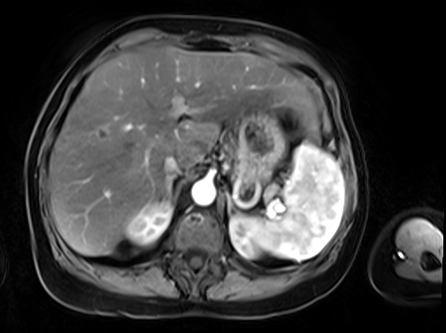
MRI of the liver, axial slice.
T1 fat-sat after contrast, arterial phase.
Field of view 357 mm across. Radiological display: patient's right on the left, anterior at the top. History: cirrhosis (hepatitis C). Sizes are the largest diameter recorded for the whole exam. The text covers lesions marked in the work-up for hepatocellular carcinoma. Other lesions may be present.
- Findings: There is a 12 mm lesion in segment 8. It shows peripheral arterial enhancement.
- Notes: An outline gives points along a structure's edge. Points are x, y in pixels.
- Position: The outline of the lesion runs through (100, 127) (104, 127) (109, 130) (108, 137) (105, 140) (101, 140) (96, 134).
- Impression: On the whole exam it was read as LI-RADS category LR-4 (probably HCC). Biopsy showed moderately differentiated hepatocellular carcinoma.